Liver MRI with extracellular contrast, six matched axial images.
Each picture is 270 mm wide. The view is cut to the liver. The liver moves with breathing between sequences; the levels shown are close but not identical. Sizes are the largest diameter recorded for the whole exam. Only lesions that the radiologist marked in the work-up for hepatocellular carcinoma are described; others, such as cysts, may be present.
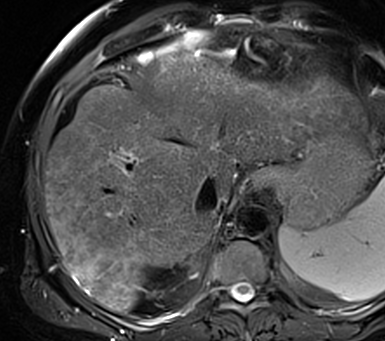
(1/6) Fat-suppressed T2. A 15 mm segment VIII observation is about isointense to the liver on T2.
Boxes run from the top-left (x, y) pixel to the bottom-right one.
Bounding box of the 15 mm observation in segment VIII: (52, 159) to (61, 168).
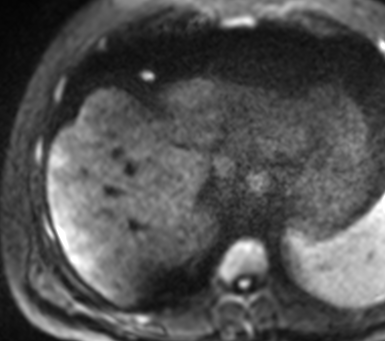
(2/6) DWI at high b-value, b800. The 15 mm observation in segment VIII has high signal on high b-value diffusion. Position of the 15 mm observation in segment VIII: (50, 149) to (69, 166).
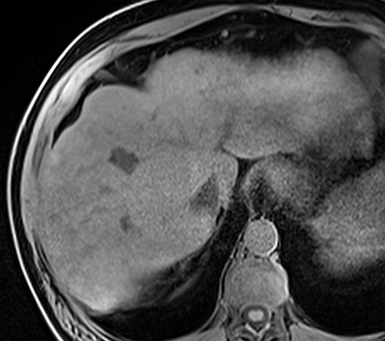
(3/6) Fat-suppressed T1 before contrast. The 15 mm observation in segment VIII is hyperintense on pre-contrast T1. Position of the 15 mm observation in segment VIII: (48, 150) to (63, 164).
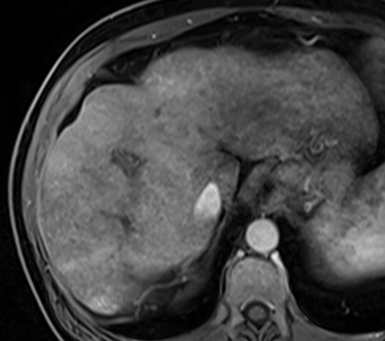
(4/6) Fat-suppressed T1, arterial phase. The 15 mm observation in segment VIII is hyperintense in the arterial phase. The 15 mm observation in segment VIII lies within (50, 154) to (62, 166).
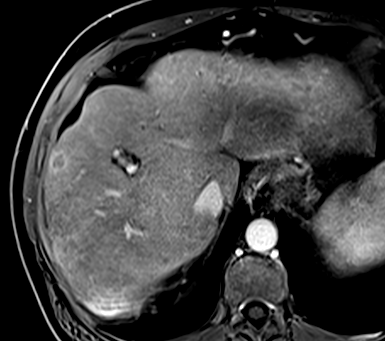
(5/6) Portal venous phase T1 with fat suppression. The 15 mm observation in segment VIII is partly darker than the liver in the portal venous phase (subtle washout) and is bordered by an enhancing capsule. The 15 mm observation in segment VIII lies within (50, 152) to (66, 170).
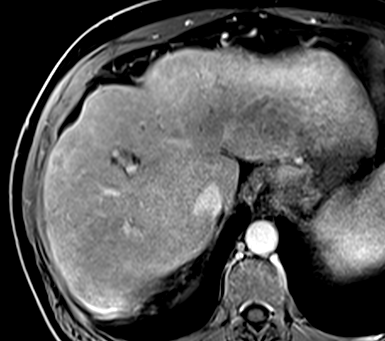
(6/6) T1 fat-sat after contrast, delayed phase. The 15 mm observation in segment VIII is about isointense to the liver in the delayed phase and is bordered by an enhancing capsule. The 15 mm observation in segment VIII lies within (52, 150) to (64, 169).
Further features on the exam: fat in the lesion. LR-5, definitely HCC. Diagnosed as hepatocellular carcinoma on imaging. Also in view: a 28 mm observation in segment VIII (LR-5, HCC by imaging).